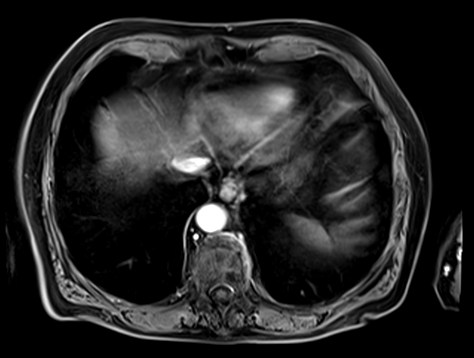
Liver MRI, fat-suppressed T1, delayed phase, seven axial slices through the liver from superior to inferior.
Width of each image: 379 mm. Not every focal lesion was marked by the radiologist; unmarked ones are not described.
1.
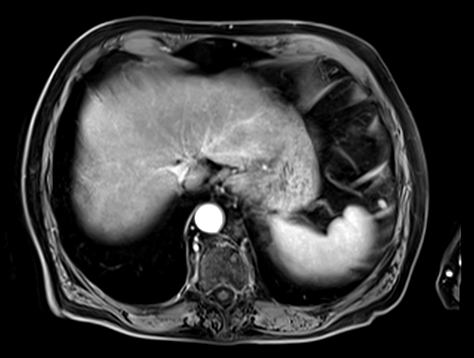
2.
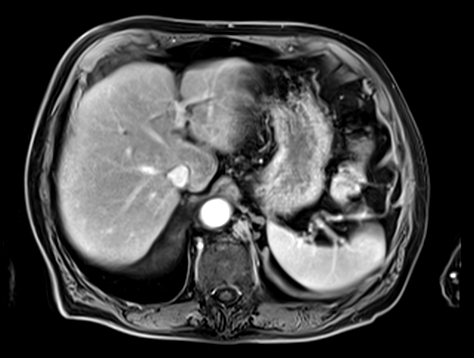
3.
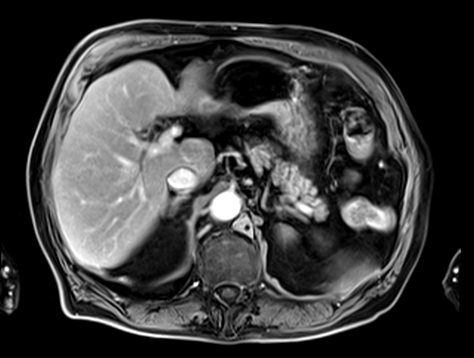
4.
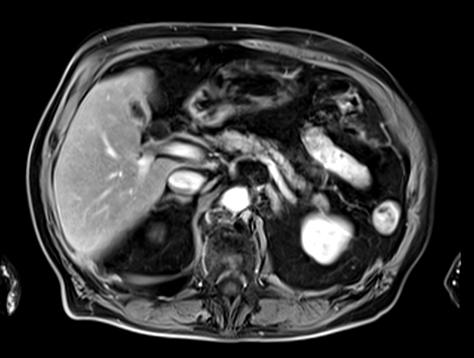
5.
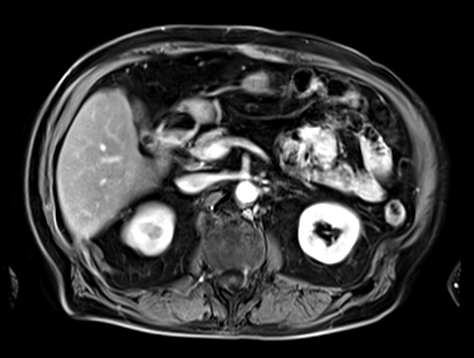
6.
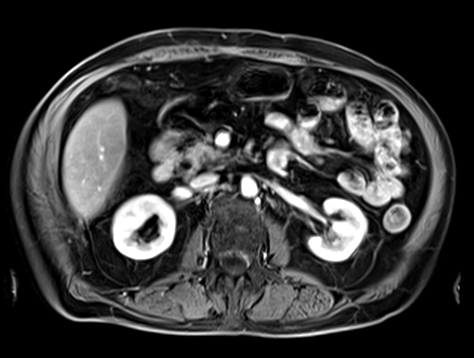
7.
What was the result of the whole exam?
No HCC was found on this exam. The liver is cirrhotic.